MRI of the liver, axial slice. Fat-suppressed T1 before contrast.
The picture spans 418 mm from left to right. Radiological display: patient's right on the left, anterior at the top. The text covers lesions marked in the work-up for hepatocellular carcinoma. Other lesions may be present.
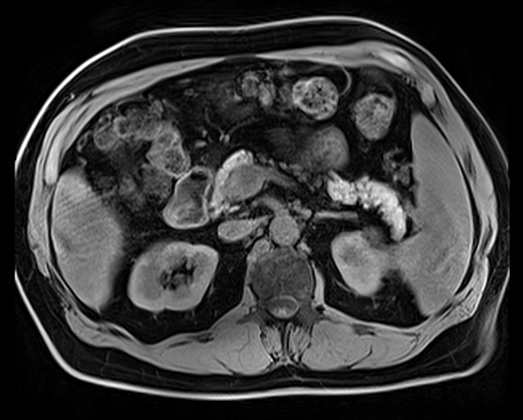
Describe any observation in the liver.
There is an 18 mm observation in segment 5. It is visible on pre-contrast T1.
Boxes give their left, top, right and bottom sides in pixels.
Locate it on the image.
The observation lies within left=68, top=186, right=84, bottom=202.
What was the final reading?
With all sequences, the radiologist's category is LR-4, probably HCC. The radiologist's working diagnosis was a dysplastic nodule.